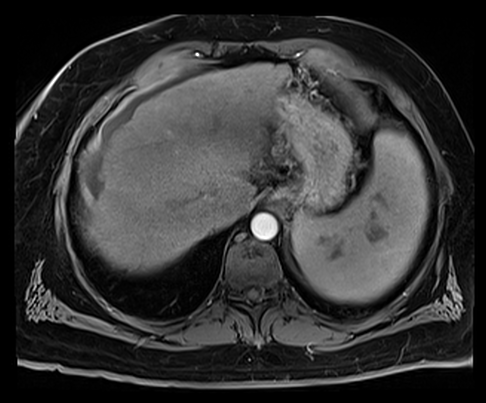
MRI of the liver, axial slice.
Arterial phase T1 with fat suppression.
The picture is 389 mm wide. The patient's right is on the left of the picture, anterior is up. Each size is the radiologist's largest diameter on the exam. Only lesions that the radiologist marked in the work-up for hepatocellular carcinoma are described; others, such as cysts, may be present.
Summary: This patient had no HCC. The liver is cirrhotic.